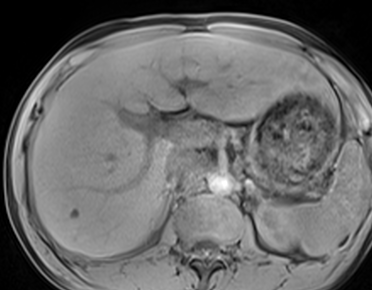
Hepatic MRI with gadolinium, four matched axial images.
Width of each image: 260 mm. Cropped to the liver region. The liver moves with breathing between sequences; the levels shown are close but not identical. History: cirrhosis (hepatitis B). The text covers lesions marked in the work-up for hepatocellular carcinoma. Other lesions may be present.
Image 1: Pre-contrast T1 with fat suppression. A 14 mm segment V lesion is about isointense to the liver on pre-contrast T1.
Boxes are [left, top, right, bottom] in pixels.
Position of the lesion in segment V: [115, 137, 126, 147].
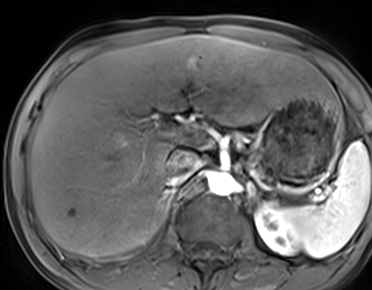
Image 2: Arterial phase T1 with fat suppression. The lesion in segment V is hyperenhancing in the arterial phase. The lesion in segment V lies within [115, 133, 127, 147].
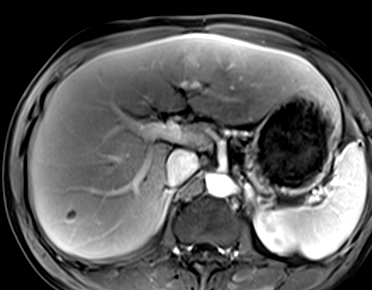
Image 3: T1 fat-sat after contrast, portal venous phase. The lesion in segment V shows subtle washout in the portal venous phase and has no enhancing capsule. The lesion in segment V lies within [117, 134, 126, 143].
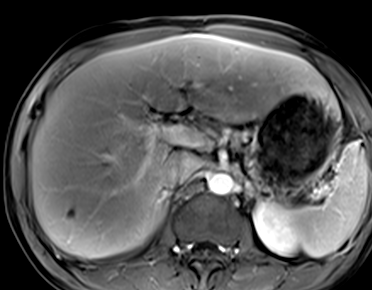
Image 4: T1 fat-sat after contrast, delayed phase. The lesion in segment V is partly darker than the liver in the delayed phase (subtle washout). Bounding box of the lesion in segment V: [115, 133, 126, 142].
These views pass off its widest part. LI-RADS category LR-5 (definitely HCC). HCC by imaging criteria. A further lesion of 12 mm in segment II is also in view (LR-5, HCC by imaging).